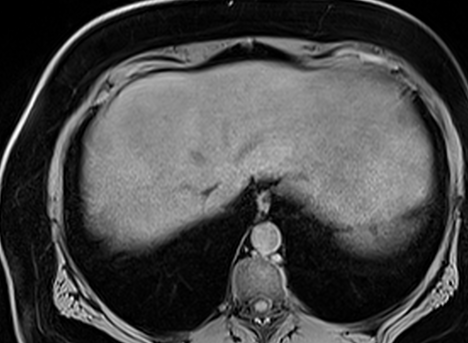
MRI of the liver with extracellular contrast, eight matched axial images.
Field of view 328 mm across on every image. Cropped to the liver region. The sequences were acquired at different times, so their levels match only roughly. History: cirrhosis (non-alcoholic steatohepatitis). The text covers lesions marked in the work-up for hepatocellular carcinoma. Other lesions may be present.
(1/8) Fat-suppressed T1 before contrast.
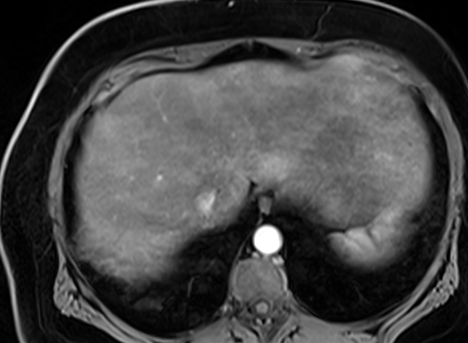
(2/8) Fat-suppressed T1, arterial phase.
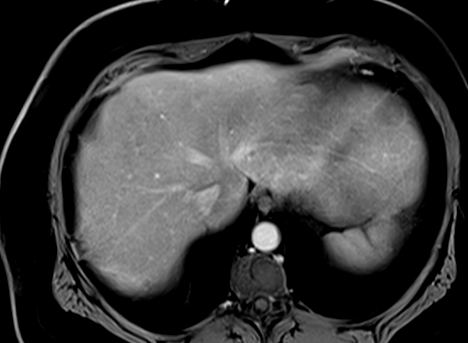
(3/8) Fat-suppressed T1, portal venous phase.
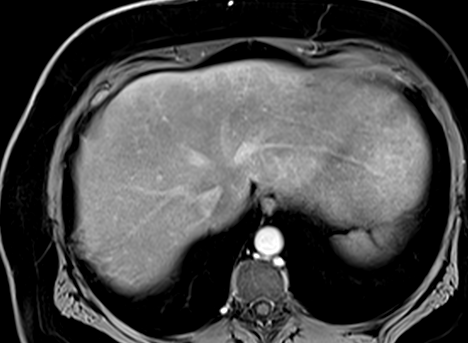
(4/8) Fat-suppressed T1, delayed phase.
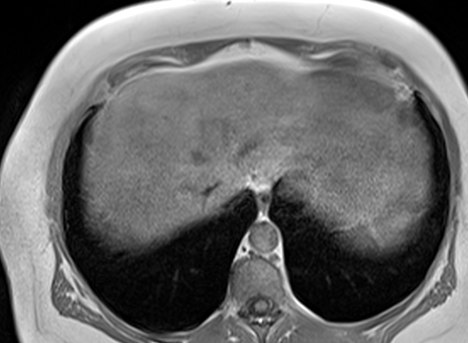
(5/8) In-phase T1.
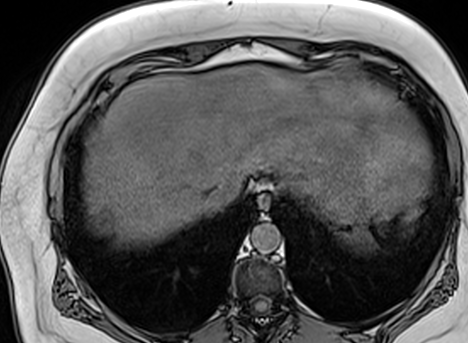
(6/8) Opposed-phase T1.
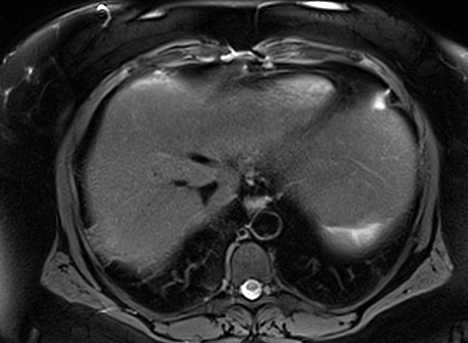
(7/8) Fat-suppressed T2.
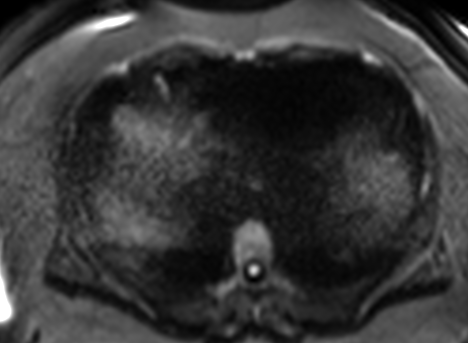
(8/8) Diffusion-weighted, high b-value (b = 800).
- Impression: No HCC was found on this exam.